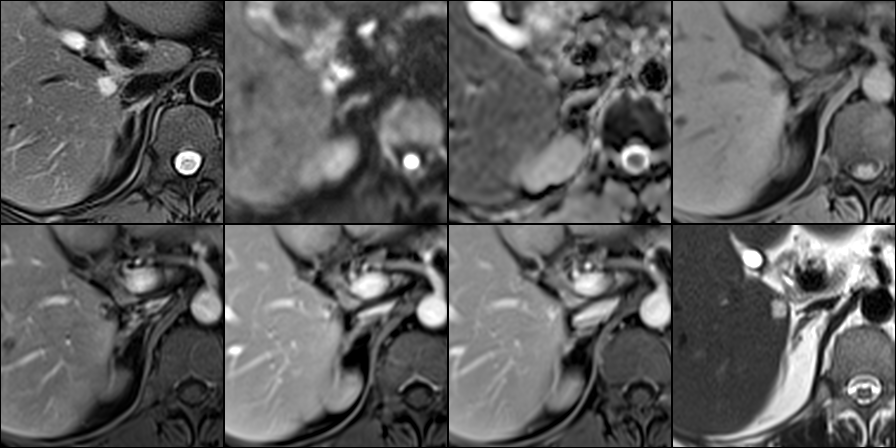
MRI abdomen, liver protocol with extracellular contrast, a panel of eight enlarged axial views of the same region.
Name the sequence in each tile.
Top row, left to right: fat-suppressed T2; high-b DWI; ADC map; pre-contrast T1. Bottom row: arterial phase; portal venous phase; delayed phase; T2 HASTE.
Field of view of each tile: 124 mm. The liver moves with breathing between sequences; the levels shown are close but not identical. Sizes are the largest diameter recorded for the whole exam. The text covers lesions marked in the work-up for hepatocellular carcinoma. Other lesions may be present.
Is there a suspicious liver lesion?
A lesion of 14 mm in segment V is seen. It is hyperintense on T2. It is hypointense on pre-contrast T1. It is darker than the liver in the arterial phase. It is darker than the liver in the portal venous phase and shows no capsule. It stays brighter than the liver in the delayed phase (no washout). It has no correlate on the ADC map.
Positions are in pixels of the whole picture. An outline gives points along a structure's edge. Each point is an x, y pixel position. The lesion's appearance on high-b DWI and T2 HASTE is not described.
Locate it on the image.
On the arterial phase tile, the outline of the lesion runs through 103,299 109,299 116,309 116,316 111,321 101,321 96,316 96,304. Outline of the lesion on the fat-suppressed T2 tile: 97,78 107,78 113,81 115,90 110,95 103,95 96,81.
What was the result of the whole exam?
Lesion of 14 mm in segment V. LR-2, probably benign. Final label: hemangioma.